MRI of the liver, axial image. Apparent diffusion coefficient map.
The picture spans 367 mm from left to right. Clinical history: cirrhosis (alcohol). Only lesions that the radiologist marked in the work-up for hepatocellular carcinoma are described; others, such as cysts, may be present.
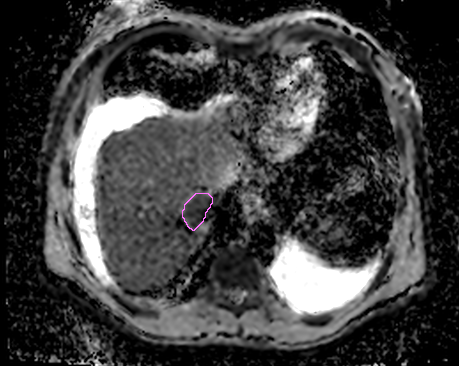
FINDINGS: A 28 mm lesion in segment VIII is seen. It can be seen on the ADC map.
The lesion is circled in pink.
Impression: On the whole exam it was read as LI-RADS category LR-5 (definitely HCC). Biopsy showed hepatocellular carcinoma.